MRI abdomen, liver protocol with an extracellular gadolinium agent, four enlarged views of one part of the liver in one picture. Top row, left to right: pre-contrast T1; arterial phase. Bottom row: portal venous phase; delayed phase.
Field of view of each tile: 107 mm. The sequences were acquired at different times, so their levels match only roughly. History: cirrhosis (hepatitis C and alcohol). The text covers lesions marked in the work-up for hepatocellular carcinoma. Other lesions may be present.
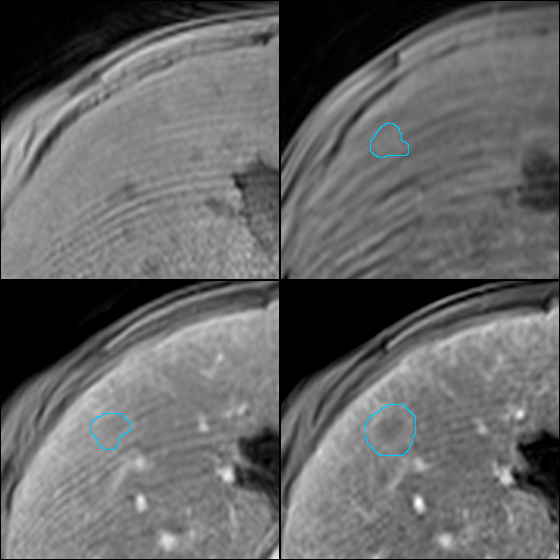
- Findings: A 22 mm segment 5 nodule is seen. It is hyperenhancing in the arterial phase. It has nearly the same signal as the liver in the portal venous phase and has an enhancing capsule. It is partly darker than the liver in the delayed phase (subtle washout). It is not visible on pre-contrast T1. It is cut away from its widest part on these views.
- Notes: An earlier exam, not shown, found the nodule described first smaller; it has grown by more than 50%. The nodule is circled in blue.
- Impression: 22 mm nodule in segment 5. LR-5, definitely HCC. Biopsy showed poorly differentiated hepatocellular carcinoma.